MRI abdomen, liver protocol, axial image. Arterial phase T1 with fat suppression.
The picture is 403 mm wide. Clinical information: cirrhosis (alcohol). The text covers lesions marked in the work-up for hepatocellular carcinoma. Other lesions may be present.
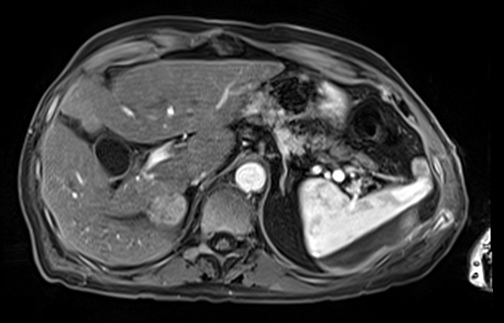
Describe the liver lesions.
35 mm segment VII observation. It enhances more than the liver in the arterial phase.
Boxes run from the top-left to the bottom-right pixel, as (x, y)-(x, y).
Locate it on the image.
Bounding box of the observation: (146, 191)-(187, 224).